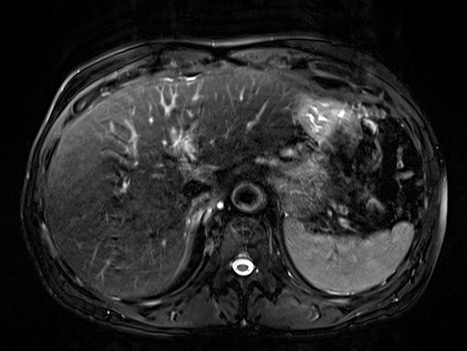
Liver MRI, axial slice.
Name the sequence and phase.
T2 fat-sat.
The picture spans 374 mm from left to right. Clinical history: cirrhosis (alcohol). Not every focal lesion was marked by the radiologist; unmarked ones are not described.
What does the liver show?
No hepatocellular carcinoma was diagnosed in this patient.